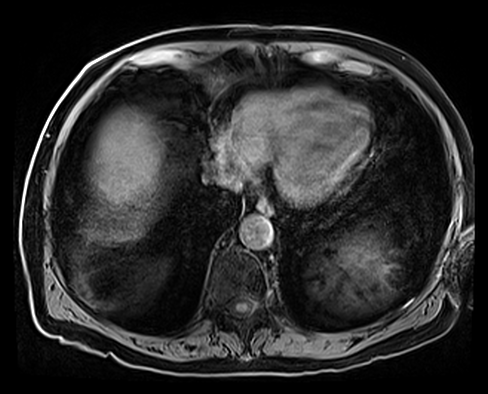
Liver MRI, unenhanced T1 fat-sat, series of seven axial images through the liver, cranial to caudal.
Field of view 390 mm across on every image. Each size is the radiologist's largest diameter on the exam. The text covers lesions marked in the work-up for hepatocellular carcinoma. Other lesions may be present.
Image 1 of 7
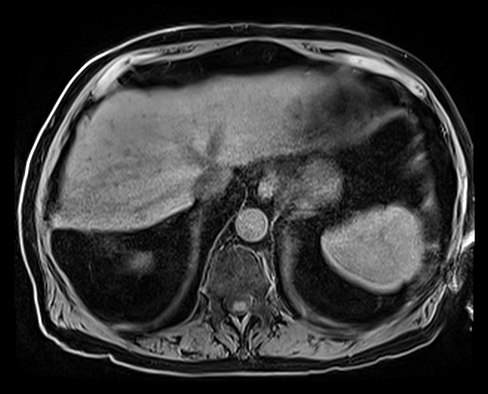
Image 2 of 7
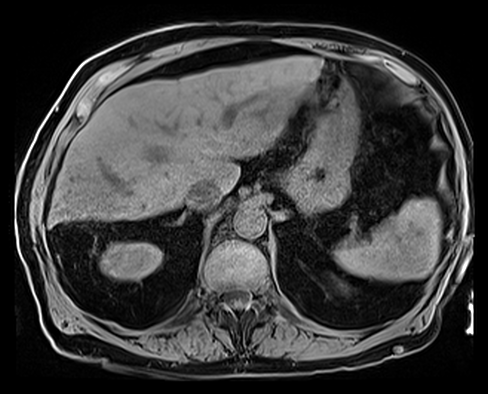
Image 3 of 7
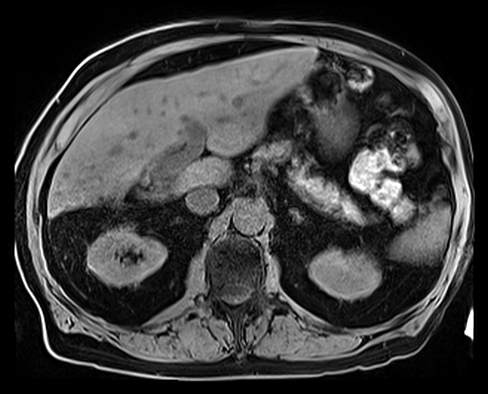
Image 4 of 7
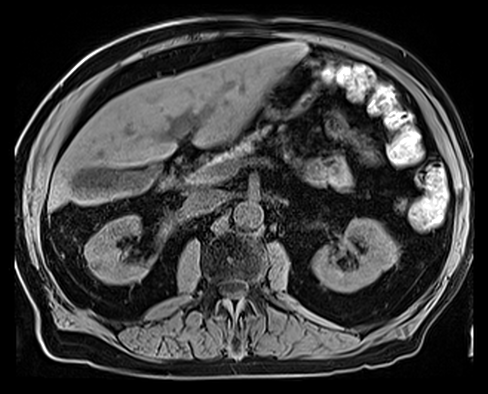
Image 5 of 7
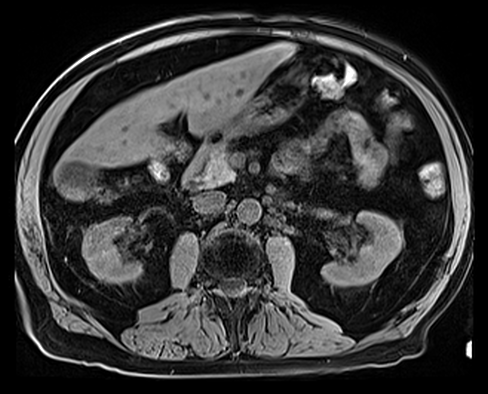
Image 6 of 7
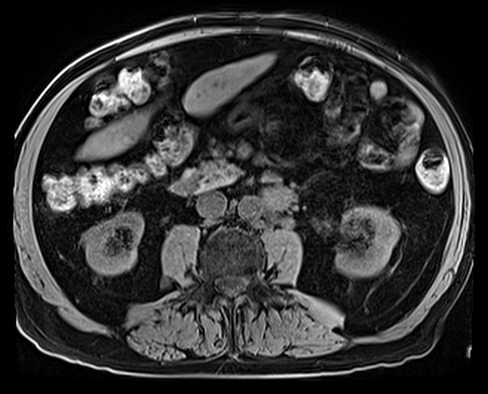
Image 7 of 7
This patient had no HCC. The liver is cirrhotic.